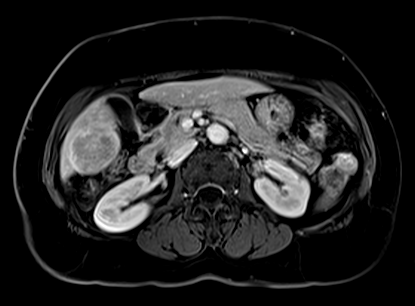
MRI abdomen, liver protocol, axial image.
Fat-suppressed T1, delayed phase.
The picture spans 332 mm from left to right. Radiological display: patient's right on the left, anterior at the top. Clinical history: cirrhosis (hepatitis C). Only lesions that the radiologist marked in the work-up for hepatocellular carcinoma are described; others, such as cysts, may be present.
FINDINGS: A lesion of 47 mm in segment V is seen. It washes out in the delayed phase and is bordered by an enhancing capsule.
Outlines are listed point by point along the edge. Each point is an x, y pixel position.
Outline of the lesion: (96, 124) (106, 126) (111, 130) (117, 136) (119, 144) (114, 156) (100, 170) (92, 173) (84, 172) (76, 169) (71, 162) (71, 142) (82, 130) (85, 130).
Impression: Reading of the full exam: LR-5, definitely HCC. Biopsy: well differentiated hepatocellular carcinoma.